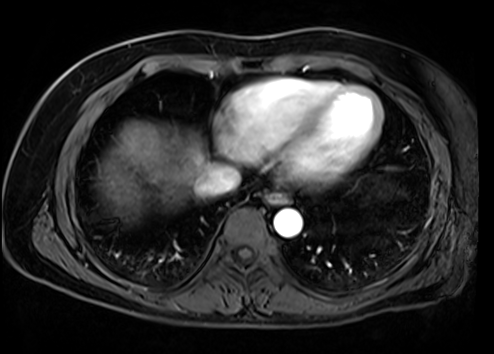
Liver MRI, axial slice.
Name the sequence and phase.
Arterial phase T1 with fat suppression.
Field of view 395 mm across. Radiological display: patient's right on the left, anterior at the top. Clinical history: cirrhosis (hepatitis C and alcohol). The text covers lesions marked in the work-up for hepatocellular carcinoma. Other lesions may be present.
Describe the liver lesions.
12 mm segment IV lesion. It enhances more than the liver in the arterial phase.
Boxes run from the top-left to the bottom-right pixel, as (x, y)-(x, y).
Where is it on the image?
Bounding box of the lesion: (193, 153)-(203, 165).
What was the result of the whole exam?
On the whole exam it was read as LI-RADS LR-4. The radiologist's working diagnosis was a dysplastic nodule.